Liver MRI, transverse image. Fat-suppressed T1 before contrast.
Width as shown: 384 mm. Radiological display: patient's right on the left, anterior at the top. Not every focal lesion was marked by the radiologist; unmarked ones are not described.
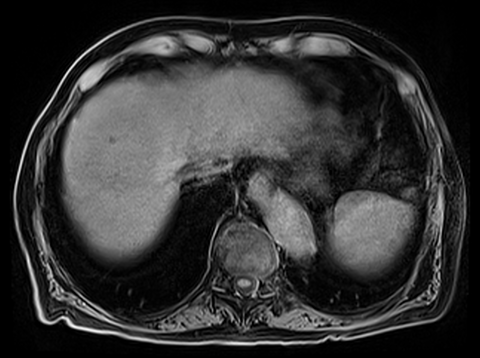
No HCC was found on this exam. Known cirrhosis.